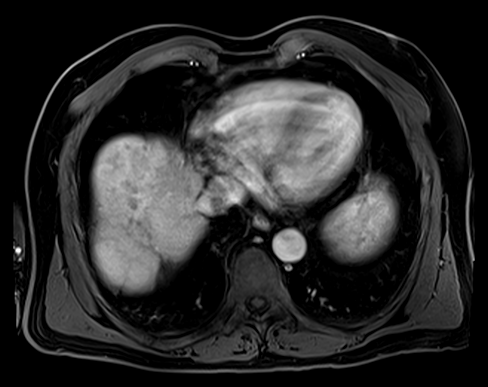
Hepatic MRI, axial image.
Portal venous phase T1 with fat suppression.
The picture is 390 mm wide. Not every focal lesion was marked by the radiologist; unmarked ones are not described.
There is a lesion of 70 mm in segment VIII. It is brighter than the liver in the portal venous phase. The radiologist also recorded an enhancing capsule in the portal venous phase. Washout in the portal venous phase was recorded for this lesion but is not obvious on this image.
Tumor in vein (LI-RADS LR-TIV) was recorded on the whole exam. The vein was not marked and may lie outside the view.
Recorded diagnosis: HCC.